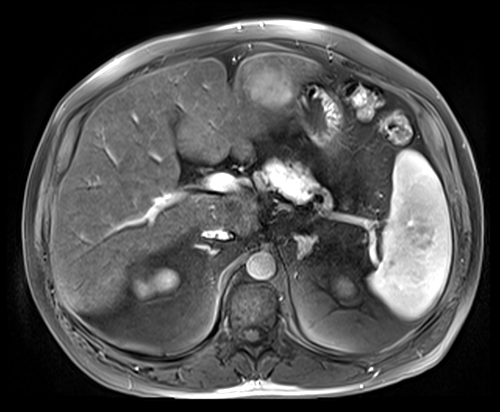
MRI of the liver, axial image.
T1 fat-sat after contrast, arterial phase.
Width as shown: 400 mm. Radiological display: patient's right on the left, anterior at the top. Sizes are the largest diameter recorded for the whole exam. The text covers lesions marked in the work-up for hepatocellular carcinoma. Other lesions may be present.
Description: 42 mm observation in segment 3. It shows arterial phase hyperenhancement.
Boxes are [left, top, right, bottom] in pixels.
The observation lies within [252, 72, 290, 107].
Summary: Reading of the full exam: LR-5, definitely HCC. Diagnosed as hepatocellular carcinoma on imaging.